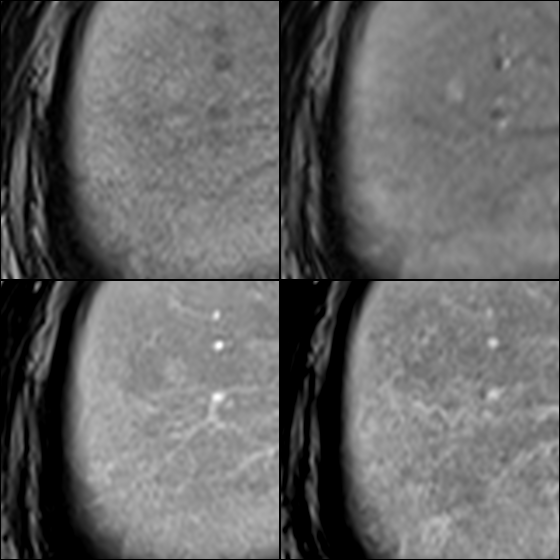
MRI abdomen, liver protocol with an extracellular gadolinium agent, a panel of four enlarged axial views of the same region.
Top row, left to right: pre-contrast T1; arterial phase. Bottom row: portal venous phase; delayed phase.
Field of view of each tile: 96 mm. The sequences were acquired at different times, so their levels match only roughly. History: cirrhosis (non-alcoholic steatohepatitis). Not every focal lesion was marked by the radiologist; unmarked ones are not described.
FINDINGS: A 9 mm nodule in segment 8 is seen. It is slightly brighter than the liver on pre-contrast T1. It is brighter than the liver in the arterial phase. It shows no washout in the portal venous phase and shows no capsule. It cannot be told from the liver in the delayed phase.
Impression: 9 mm nodule in segment 8. Major features: arterial phase hyperenhancement. LI-RADS LR-3. The radiologist's working diagnosis was a dysplastic nodule.